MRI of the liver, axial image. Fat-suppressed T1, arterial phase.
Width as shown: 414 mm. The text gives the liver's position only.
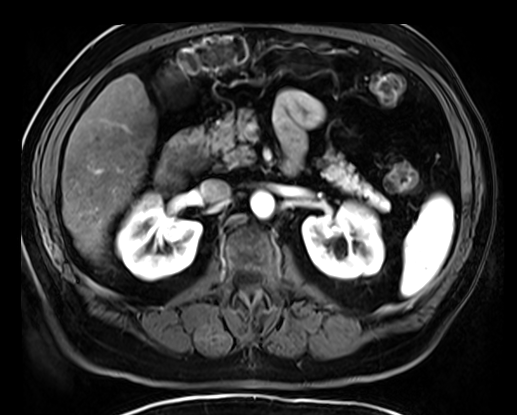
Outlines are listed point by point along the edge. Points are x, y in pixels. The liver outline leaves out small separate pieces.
The outline of the liver runs through 125,78 137,79 142,95 151,112 152,125 147,154 138,181 128,198 108,221 105,227 108,241 108,270 98,266 83,253 79,248 74,235 67,227 64,214 63,179 65,175 68,148 76,129 106,91. Another part of it: 186,148 193,148 198,152 197,165 192,168 182,169 180,171 180,180 177,184 162,184 158,182 156,180 156,173 169,150 177,152.